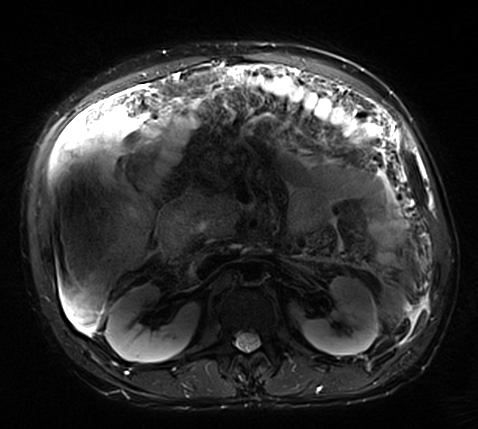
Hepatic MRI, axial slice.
Fat-suppressed T2.
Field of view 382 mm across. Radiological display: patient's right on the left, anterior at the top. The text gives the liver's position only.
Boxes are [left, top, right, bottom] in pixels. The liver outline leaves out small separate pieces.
Bounding box of the liver: [60, 184, 116, 279].